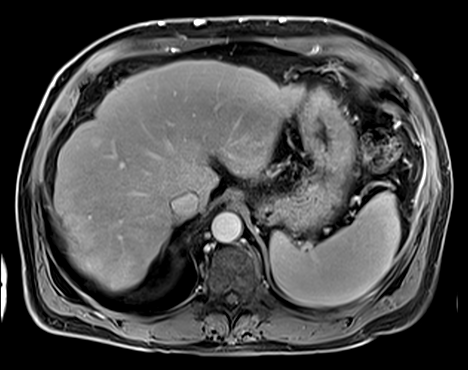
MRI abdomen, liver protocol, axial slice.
Portal venous phase T1 with fat suppression.
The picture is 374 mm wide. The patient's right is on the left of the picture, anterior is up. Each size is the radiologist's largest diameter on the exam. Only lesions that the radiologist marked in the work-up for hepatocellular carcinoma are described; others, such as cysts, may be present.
- Findings: There is a 12 mm segment 8 observation. It shows no washout in the portal venous phase and shows no capsule.